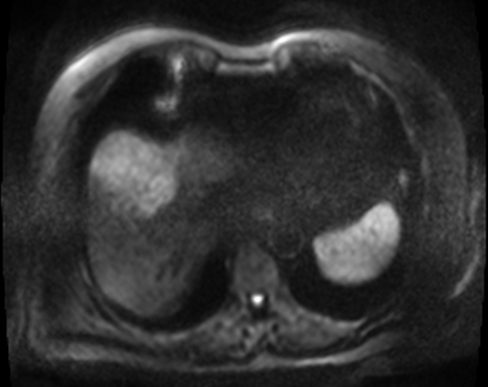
MRI abdomen, liver protocol, transverse image.
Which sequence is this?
DWI at high b-value (b = 800 s/mm²).
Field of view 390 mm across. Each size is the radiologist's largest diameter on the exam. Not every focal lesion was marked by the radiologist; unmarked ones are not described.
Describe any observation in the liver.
An observation of 70 mm in segment 8 is seen. It is hyperintense on high b-value diffusion.
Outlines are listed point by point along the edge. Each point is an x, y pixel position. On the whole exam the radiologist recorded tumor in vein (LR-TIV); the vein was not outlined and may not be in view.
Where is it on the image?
Outline of the observation: 120,132 147,140 166,153 175,170 173,197 147,217 135,217 114,210 92,170 92,159 102,142.
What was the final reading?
Recorded diagnosis: HCC.